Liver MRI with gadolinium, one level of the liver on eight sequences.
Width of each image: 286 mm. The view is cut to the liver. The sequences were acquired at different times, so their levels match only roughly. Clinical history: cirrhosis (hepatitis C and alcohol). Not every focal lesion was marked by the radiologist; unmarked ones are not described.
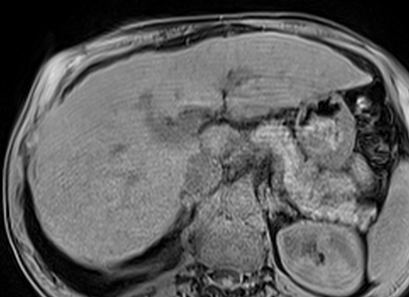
1. Unenhanced T1 fat-sat. The 11 mm lesion in segment 5 is not visible on pre-contrast T1.
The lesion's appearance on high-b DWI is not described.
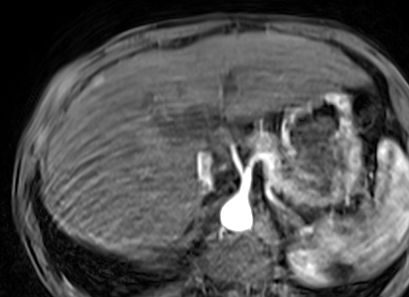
2. Arterial phase, first of three in one breath-hold. The lesion shows arterial phase hyperenhancement.
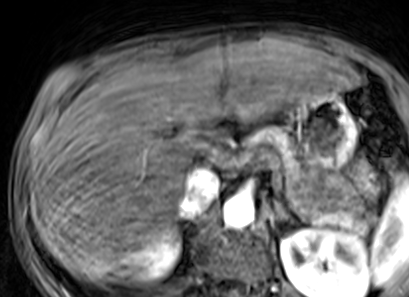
3. Arterial phase, second of three in one breath-hold.
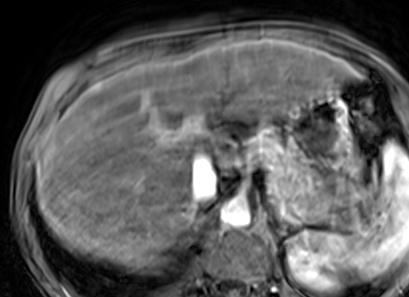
4. Third of three arterial acquisitions.
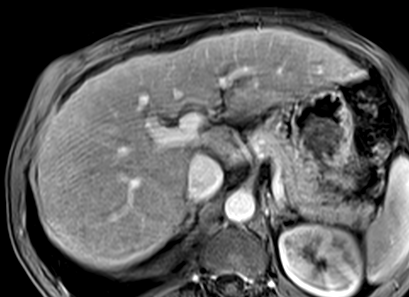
5. Portal venous phase T1 with fat suppression. The lesion has no correlate in the portal venous phase.
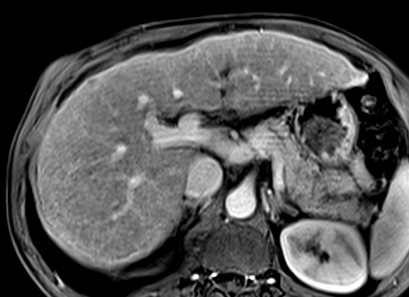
6. T1 fat-sat after contrast, delayed phase. The lesion is about isointense to the liver in the delayed phase and has an enhancing capsule.
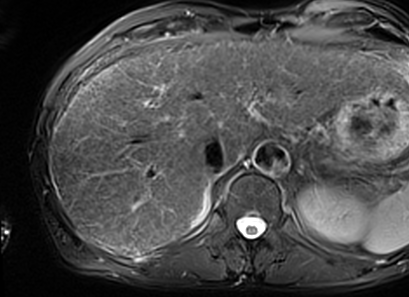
7. T2 with fat suppression. The lesion is not visible on T2.
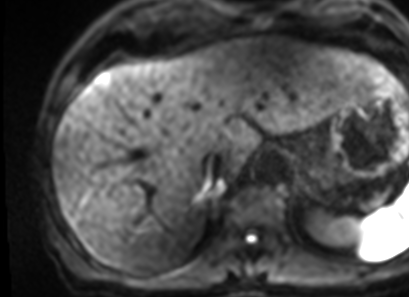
8. DWI at high b-value (b = 800 s/mm²).
The radiologist also recorded washout in the delayed phase, which is at most subtle on these images. Major features: arterial phase hyperenhancement, washout and an enhancing capsule. LI-RADS category LR-5 (definitely HCC). Diagnosed as hepatocellular carcinoma on imaging.